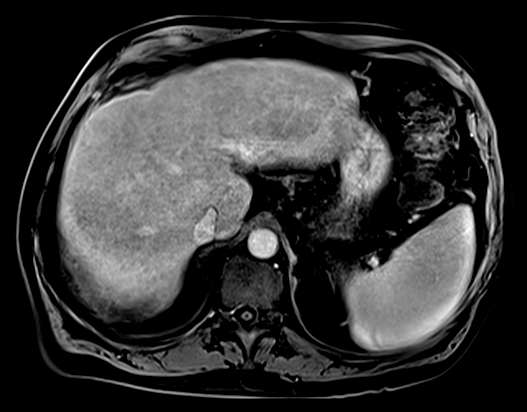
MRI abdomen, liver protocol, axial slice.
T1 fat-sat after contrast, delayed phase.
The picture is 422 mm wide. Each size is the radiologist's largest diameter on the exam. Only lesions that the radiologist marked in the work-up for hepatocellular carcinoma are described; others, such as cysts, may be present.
{"impression": "No HCC was found on this exam. Known cirrhosis."}